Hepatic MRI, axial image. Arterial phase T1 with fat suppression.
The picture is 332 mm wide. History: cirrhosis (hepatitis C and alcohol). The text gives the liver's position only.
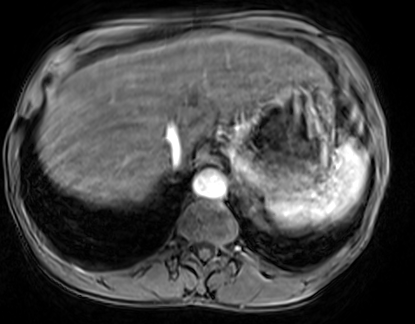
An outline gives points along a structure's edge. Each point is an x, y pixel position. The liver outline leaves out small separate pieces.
The outline of the liver runs through 230,42 249,43 283,49 308,61 317,71 314,75 305,75 281,81 266,91 236,102 227,110 215,111 210,117 208,128 194,134 188,140 185,147 184,133 181,123 175,116 169,118 161,127 161,140 167,150 169,166 164,166 149,180 138,186 125,190 114,191 88,189 73,185 59,175 51,158 51,130 64,91 71,81 92,71 145,55 198,44.